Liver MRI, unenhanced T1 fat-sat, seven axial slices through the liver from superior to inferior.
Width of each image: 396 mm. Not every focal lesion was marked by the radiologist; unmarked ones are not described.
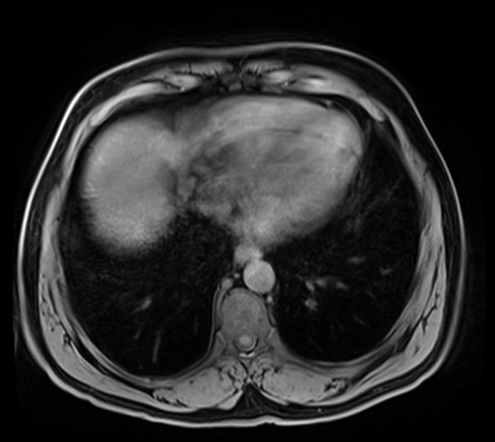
(1/7)
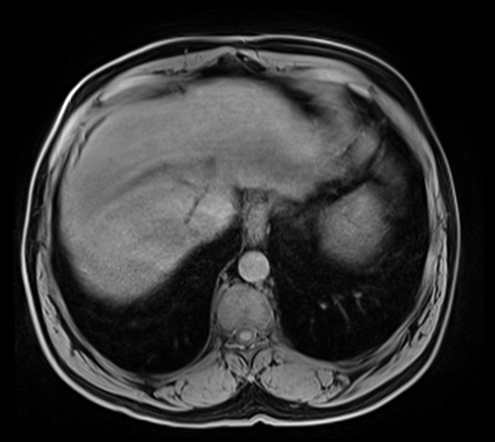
(2/7)
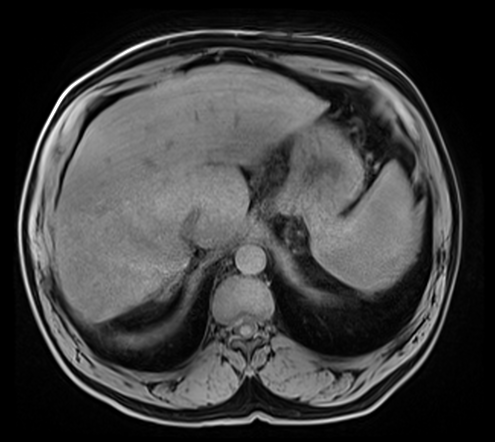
(3/7)
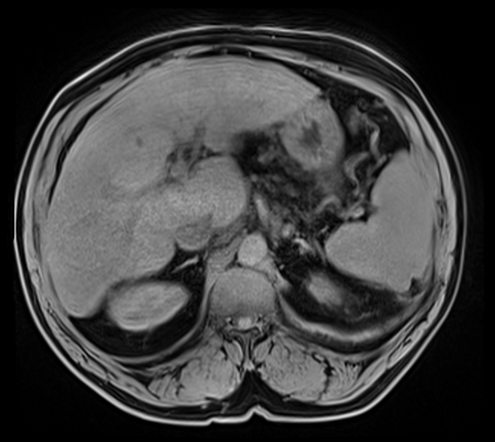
(4/7)
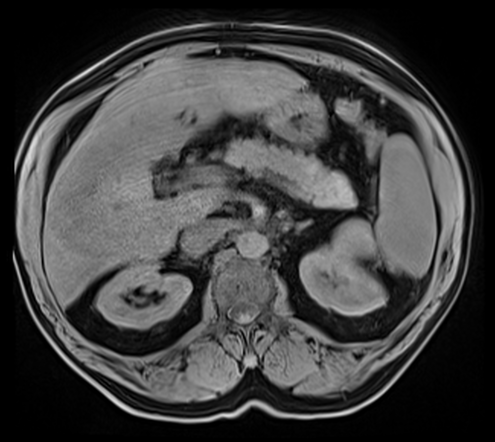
(5/7)
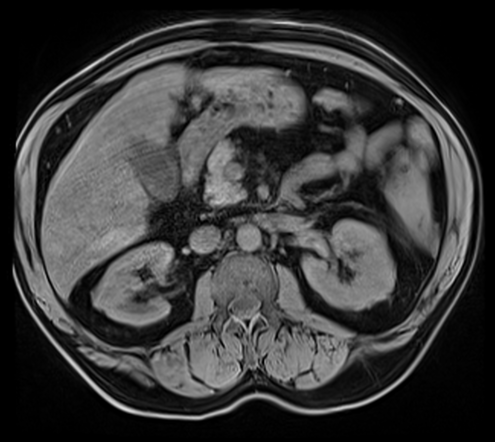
(6/7)
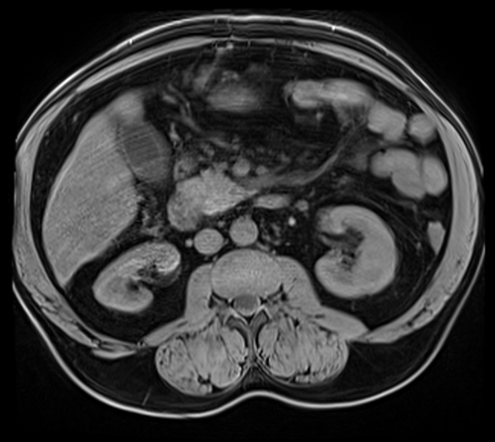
(7/7)
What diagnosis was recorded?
This patient had no HCC. The liver is cirrhotic.